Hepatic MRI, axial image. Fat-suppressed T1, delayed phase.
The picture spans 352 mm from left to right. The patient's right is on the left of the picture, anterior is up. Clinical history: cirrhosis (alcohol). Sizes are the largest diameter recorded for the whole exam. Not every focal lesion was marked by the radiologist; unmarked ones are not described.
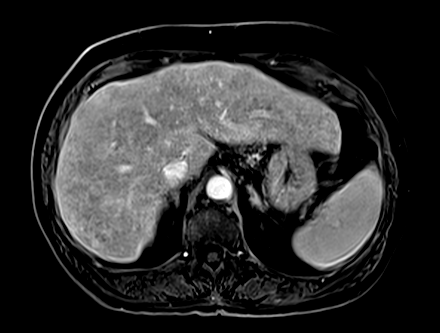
- Findings: This image shows a 30 mm observation in segment 7. It washes out in the delayed phase. It is cut away from its widest part here. The radiologist also recorded an enhancing capsule in the delayed phase.